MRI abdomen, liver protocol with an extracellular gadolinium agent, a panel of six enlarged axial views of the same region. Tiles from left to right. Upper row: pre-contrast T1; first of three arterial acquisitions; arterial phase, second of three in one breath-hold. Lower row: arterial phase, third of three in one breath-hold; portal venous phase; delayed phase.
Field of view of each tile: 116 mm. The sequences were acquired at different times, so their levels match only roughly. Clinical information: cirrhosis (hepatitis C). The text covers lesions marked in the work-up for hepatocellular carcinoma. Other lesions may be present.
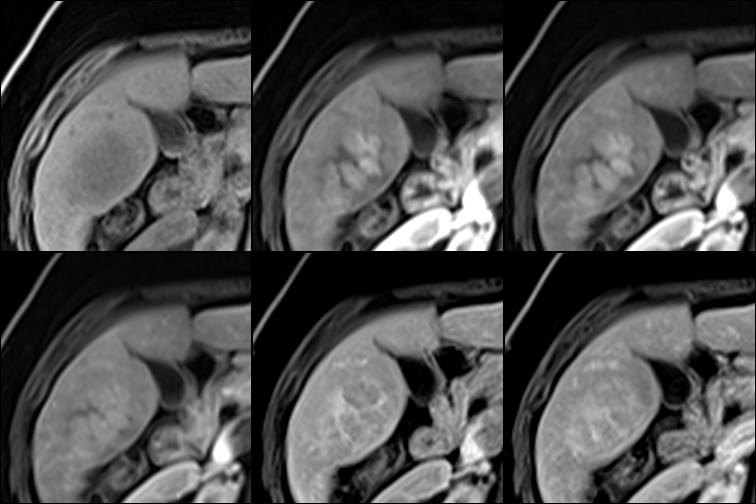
An observation of 47 mm in segment V is seen. It has low signal on pre-contrast T1. It is hyperenhancing in the arterial phase. It shows subtle washout in the portal venous phase. It has nearly the same signal as the liver in the delayed phase. An enhancing capsule was recorded for this lesion.
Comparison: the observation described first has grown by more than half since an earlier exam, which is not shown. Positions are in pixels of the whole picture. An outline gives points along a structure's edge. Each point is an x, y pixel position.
On the third arterial phase tile, the outline of the observation runs through (115, 385) (121, 385) (132, 392) (141, 405) (142, 416) (136, 426) (107, 454) (86, 457) (75, 447) (71, 439) (75, 401) (89, 391). Also recorded: mosaic architecture. LI-RADS category LR-5 (definitely HCC). Biopsy: well differentiated hepatocellular carcinoma.